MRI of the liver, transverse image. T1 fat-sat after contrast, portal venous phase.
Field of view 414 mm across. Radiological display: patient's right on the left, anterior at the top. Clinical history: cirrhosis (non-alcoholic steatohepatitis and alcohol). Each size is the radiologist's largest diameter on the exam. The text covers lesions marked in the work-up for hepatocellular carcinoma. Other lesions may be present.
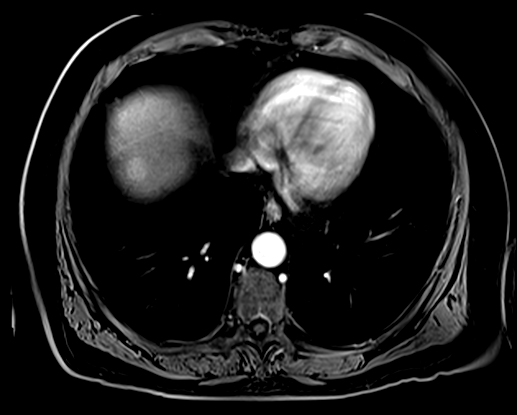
This image shows a lesion of 1.9 cm in segment VIII. It is brighter than the liver in the portal venous phase and has no enhancing capsule. Washout in the portal venous phase was recorded for this lesion but is not obvious on this image.
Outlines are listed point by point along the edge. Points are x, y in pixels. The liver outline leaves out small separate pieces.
On the whole exam it was read as LR-4, probably HCC. Recorded as a presumed dysplastic nodule; not diagnosed as HCC.
Liver outline: 182,86 198,102 198,106 211,130 211,146 209,148 209,153 202,165 200,165 199,168 191,174 189,181 176,194 158,204 154,202 139,202 128,196 120,186 113,172 107,151 108,122 110,117 126,101 127,98 138,90 148,89 151,87.